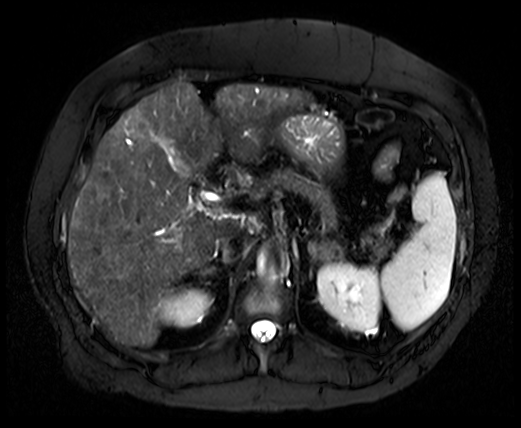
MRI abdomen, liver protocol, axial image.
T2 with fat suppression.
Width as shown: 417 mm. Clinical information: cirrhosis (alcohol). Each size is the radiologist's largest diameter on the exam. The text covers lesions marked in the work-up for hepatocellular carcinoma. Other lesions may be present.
Reading: 25 mm observation in segment III. It can be seen on T2.
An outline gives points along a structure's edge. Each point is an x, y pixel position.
The outline of the observation runs through 242,138 249,138 256,146 256,151 251,159 241,159 233,150 234,144.